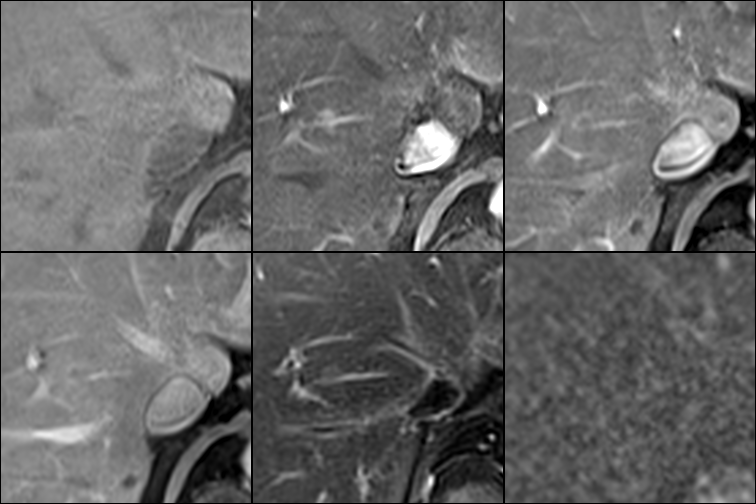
MRI of the liver with extracellular contrast, six enlarged views of one part of the liver in one picture.
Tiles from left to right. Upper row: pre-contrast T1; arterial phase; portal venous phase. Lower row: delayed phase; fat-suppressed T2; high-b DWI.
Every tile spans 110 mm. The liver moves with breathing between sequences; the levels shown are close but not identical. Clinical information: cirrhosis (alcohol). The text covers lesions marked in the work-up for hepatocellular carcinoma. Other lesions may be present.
Reading: This image shows a 1.3 cm lesion in segment VIII. It can be seen on pre-contrast T1. It enhances more than the liver in the arterial phase. It is partly darker than the liver in the portal venous phase (subtle washout) and is bordered by an enhancing capsule. It shows subtle washout in the delayed phase. It is slightly brighter than the liver on T2. It is not visible on high b-value diffusion. It is cut away from its widest part on these views.
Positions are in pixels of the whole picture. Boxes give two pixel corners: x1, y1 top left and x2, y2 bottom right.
Position of the lesion in segment VIII on the delayed phase tile: x1=70 y1=365 x2=87 y2=380.
Conclusion: 1.3 cm segment VIII lesion. Major features: arterial phase hyperenhancement, washout and an enhancing capsule. Further features on the exam: fat in the lesion. LR-5, definitely HCC. Diagnosed as hepatocellular carcinoma on imaging. A further 1.2 cm lesion in segment VI is also in view (LR-5, HCC by imaging).